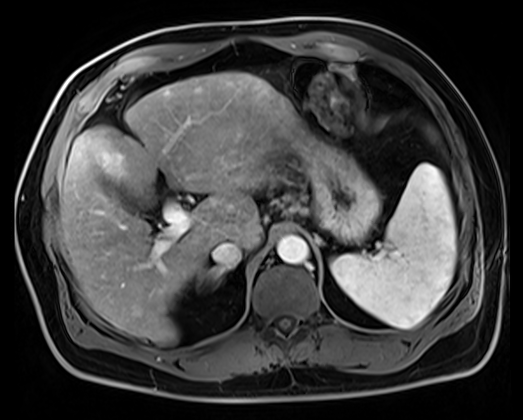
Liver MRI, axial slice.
Fat-suppressed T1, arterial phase.
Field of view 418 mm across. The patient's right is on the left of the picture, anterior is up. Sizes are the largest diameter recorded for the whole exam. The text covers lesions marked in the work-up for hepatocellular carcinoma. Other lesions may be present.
A 32 mm segment IV lesion is seen. It enhances more than the liver in the arterial phase. Reading of the full exam: LR-5 (definitely HCC). Diagnosed as hepatocellular carcinoma on imaging.